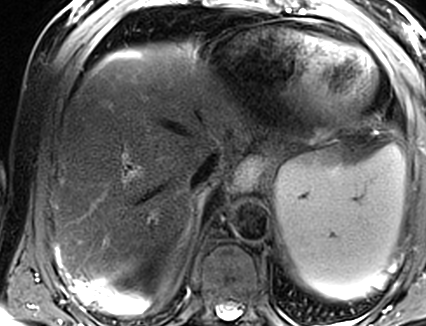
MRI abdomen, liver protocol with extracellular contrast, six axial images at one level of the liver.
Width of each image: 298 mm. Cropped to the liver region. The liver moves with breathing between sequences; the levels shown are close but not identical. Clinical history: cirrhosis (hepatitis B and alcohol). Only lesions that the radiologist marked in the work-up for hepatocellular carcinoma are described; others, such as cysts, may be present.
1. T2 fat-sat.
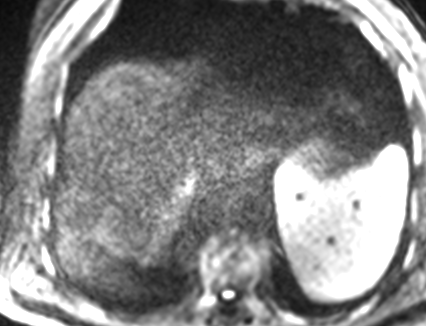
2. DWI at high b-value (b = 800 s/mm²).
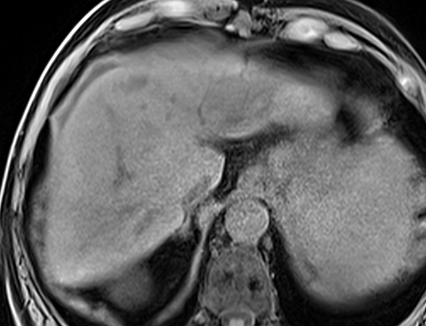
3. Pre-contrast T1 with fat suppression.
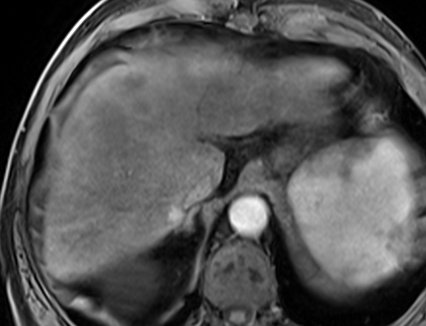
4. T1 fat-sat after contrast, arterial phase.
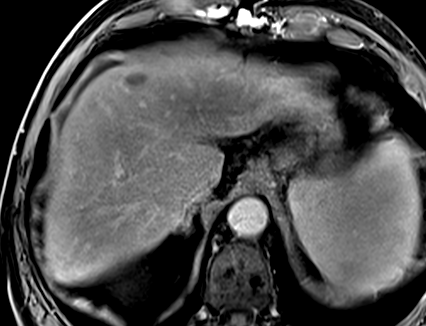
5. T1 fat-sat after contrast, portal venous phase.
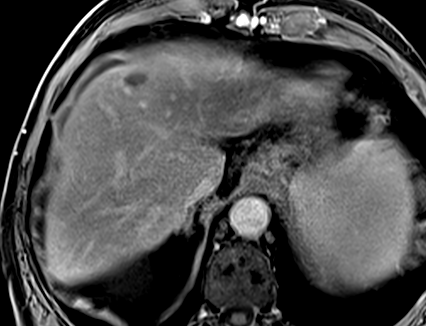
6. Delayed phase T1 with fat suppression.
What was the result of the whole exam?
No HCC was found on this exam.